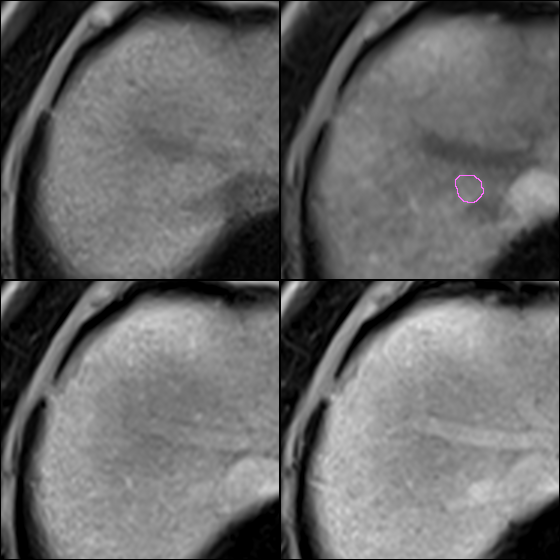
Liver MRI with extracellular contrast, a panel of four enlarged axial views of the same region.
Tiles from left to right. Upper row: pre-contrast T1; arterial phase. Lower row: portal venous phase; delayed phase.
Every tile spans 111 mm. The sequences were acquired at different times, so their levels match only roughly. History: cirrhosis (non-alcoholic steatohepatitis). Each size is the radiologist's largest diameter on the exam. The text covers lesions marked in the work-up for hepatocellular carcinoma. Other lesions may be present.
A 13 mm lesion in segment 8 is seen. It shows arterial phase hyperenhancement. It is not visible on pre-contrast T1, in the portal venous phase or in the delayed phase. Seen only after contrast and without washout or capsule, it fits nodule-like arterial phase hyperenhancement (NAPH).
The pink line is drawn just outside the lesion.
Major features: arterial phase hyperenhancement. LI-RADS category LR-3 (intermediate probability of malignancy). Recorded as a presumed dysplastic nodule; not diagnosed as HCC.